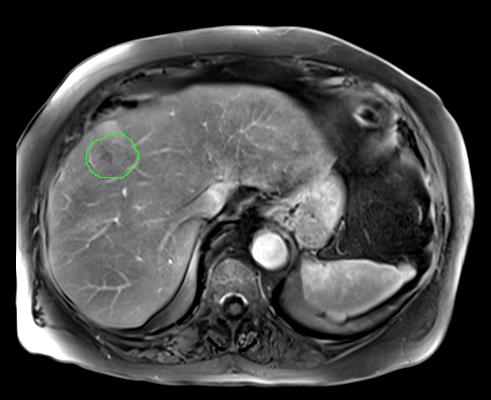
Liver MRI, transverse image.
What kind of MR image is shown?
Portal venous phase T1 with fat suppression.
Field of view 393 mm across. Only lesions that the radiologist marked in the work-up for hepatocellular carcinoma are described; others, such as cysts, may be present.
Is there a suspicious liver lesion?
5.7 cm lesion in segment 8. It washes out in the portal venous phase. This slice passes off its center. The radiologist also recorded an enhancing capsule in the portal venous phase.
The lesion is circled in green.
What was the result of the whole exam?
Reading of the full exam: LR-5 (definitely HCC). HCC by imaging criteria.